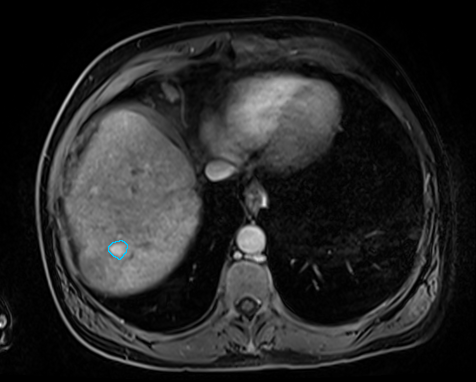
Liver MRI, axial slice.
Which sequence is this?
Arterial phase T1 with fat suppression.
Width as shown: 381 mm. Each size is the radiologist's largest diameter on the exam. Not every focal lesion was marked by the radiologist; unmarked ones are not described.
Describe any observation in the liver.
There is a 1.3 cm nodule in segment VII. It enhances more than the liver in the arterial phase.
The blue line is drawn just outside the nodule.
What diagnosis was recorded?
Reading of the full exam: LR-2, probably benign. Final label: hemangioma.